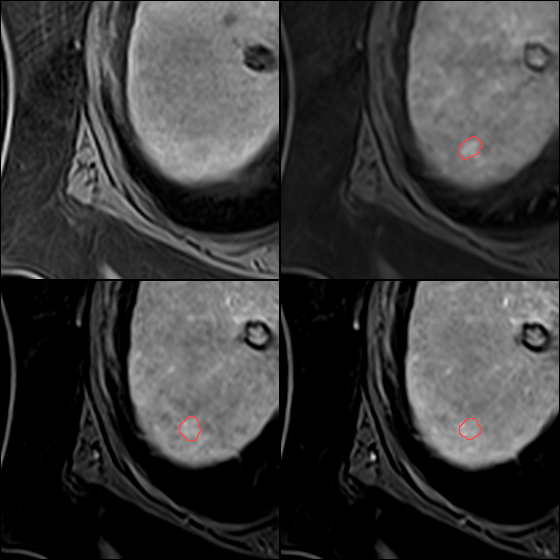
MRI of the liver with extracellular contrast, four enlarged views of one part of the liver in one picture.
Tiles from left to right. Upper row: pre-contrast T1; arterial phase. Lower row: portal venous phase; delayed phase.
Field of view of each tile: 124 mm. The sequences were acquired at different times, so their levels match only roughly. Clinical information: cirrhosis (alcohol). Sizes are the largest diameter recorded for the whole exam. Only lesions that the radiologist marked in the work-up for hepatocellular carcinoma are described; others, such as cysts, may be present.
Description: This image shows an 11 mm segment 8 lesion. It enhances more than the liver in the arterial phase. It stays brighter than the liver in the portal venous phase (no washout) and has no enhancing capsule. It shows no washout in the delayed phase. It is not visible on pre-contrast T1. Seen only after contrast and without washout or capsule, it fits nodule-like arterial phase hyperenhancement (NAPH).
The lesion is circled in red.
Summary: Lesion of 11 mm in segment 8. LI-RADS category LR-3 (intermediate probability of malignancy). The radiologist's working diagnosis was a dysplastic nodule.